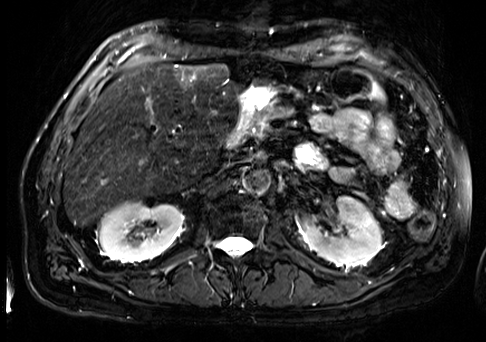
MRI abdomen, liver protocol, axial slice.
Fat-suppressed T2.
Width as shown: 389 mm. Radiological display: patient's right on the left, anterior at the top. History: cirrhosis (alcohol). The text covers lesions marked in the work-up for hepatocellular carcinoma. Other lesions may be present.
{"impression": "No HCC was found on this exam."}